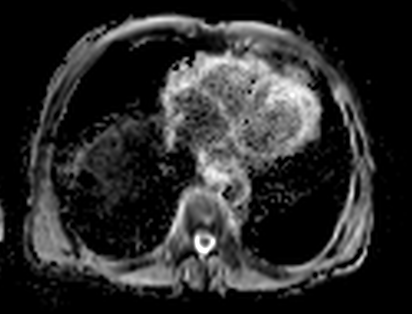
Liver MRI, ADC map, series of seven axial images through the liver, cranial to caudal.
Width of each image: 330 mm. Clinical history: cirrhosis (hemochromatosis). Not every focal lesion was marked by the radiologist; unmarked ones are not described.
1.
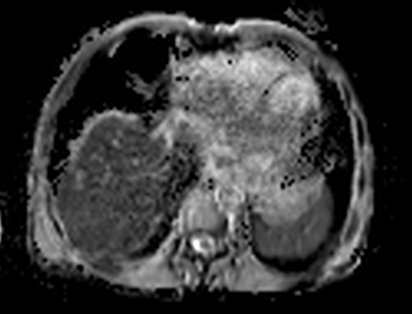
2. A 12 mm segment 7 observation has a higher ADC than the liver.
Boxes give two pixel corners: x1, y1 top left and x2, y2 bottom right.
Bounding box of the observation in segment 7: x1=73 y1=169 x2=89 y2=188.
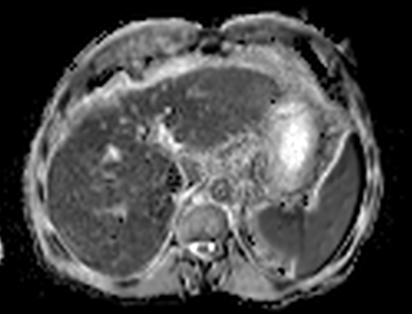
3.
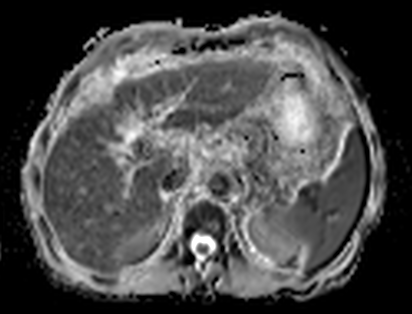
4.
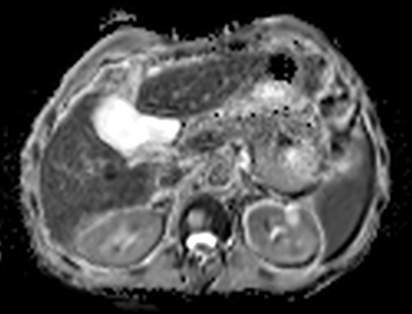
5. A 15 mm observation in segment 5 has a lower ADC than the liver. The observation in segment 5 lies within x1=103 y1=166 x2=119 y2=182.
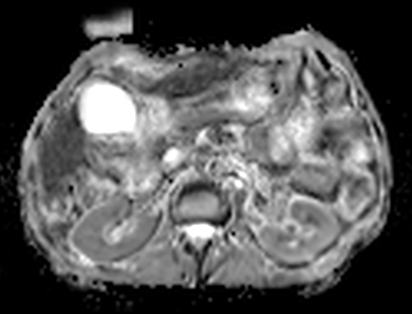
6.
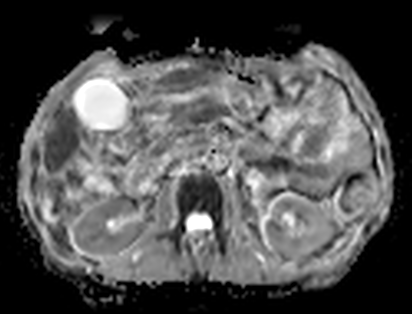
7.
Findings: The observation of 10 mm in segment 6 has no correlate on the ADC map.
IMPRESSION: Marked on the whole exam (three): observation of 12 mm in segment 7, LR-4, presumed dysplastic nodule; 10 mm segment 6 observation, LR-4, presumed dysplastic nodule; 15 mm observation in segment 5, LR-4, biopsy-proven HCC. Recorded pattern: multiple tumors; Barcelona criteria: early stage. Background liver as recorded for the exam: mild cirrhotic distortion and varices as a sign of portal hypertension.